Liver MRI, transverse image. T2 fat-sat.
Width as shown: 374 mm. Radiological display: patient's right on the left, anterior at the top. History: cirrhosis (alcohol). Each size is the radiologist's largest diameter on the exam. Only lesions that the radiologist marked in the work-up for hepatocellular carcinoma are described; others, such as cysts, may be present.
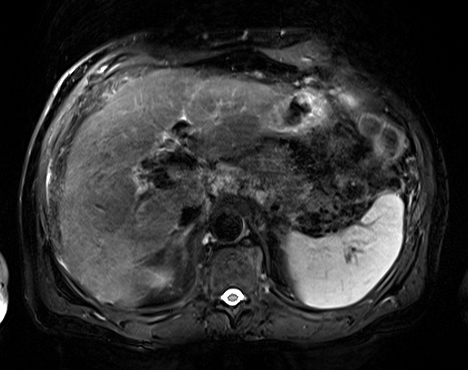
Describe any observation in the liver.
A 1.6 cm lesion in segment III is seen. It is slightly brighter than the liver on T2.
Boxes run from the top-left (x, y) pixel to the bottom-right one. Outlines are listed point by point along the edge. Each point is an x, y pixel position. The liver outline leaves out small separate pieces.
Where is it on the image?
Bounding box of the lesion: (194, 113) to (212, 131).
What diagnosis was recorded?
On the whole exam it was read as LI-RADS LR-4. Biopsy showed moderately differentiated hepatocellular carcinoma.
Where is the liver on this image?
Liver outline: 162,72 182,72 191,75 196,81 233,81 248,86 277,89 282,94 258,118 253,131 245,142 234,150 223,151 215,155 207,155 195,150 196,134 188,116 185,114 166,115 159,134 152,143 138,154 134,169 135,184 131,204 138,211 159,191 173,193 188,182 194,184 200,199 194,203 185,204 165,241 157,248 144,253 132,264 128,287 106,298 97,295 81,280 72,271 68,262 66,204 70,186 73,145 84,124 106,109 127,89 147,77.